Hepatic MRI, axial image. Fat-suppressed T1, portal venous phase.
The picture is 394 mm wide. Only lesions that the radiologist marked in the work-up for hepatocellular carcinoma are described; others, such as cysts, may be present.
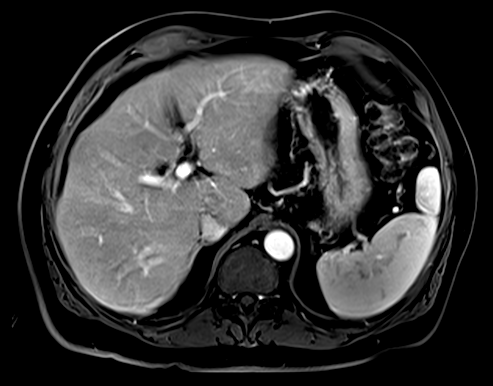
This patient had no HCC. Background: cirrhosis.